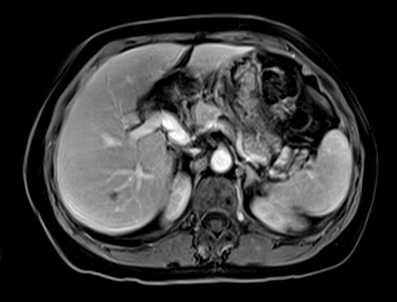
Hepatic MRI, transverse image.
Fat-suppressed T1, portal venous phase.
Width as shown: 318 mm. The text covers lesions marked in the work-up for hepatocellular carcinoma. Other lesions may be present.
Description: There is a 14 mm segment 6 lesion. It washes out in the portal venous phase. It is cut away from its widest part here.
Summary: Reading of the full exam: LR-M (probably or definitely malignant, not specific for HCC). Biopsy showed moderately differentiated hepatocellular carcinoma.